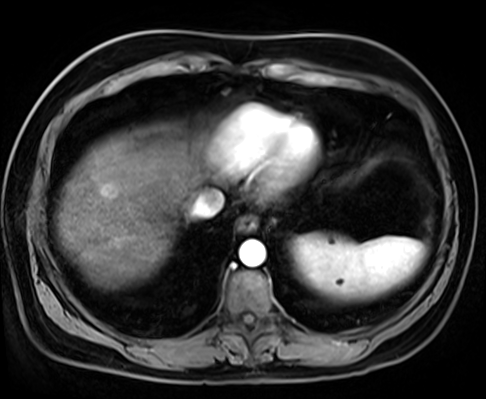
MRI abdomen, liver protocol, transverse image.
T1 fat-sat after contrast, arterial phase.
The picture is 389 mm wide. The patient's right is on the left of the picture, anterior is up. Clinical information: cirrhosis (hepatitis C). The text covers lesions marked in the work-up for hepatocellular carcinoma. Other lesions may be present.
Reading: 14 mm observation in segment VIII. It enhances more than the liver in the arterial phase.